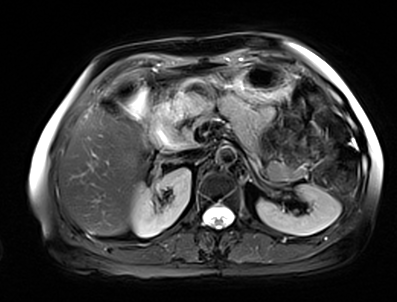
MRI of the liver, axial image.
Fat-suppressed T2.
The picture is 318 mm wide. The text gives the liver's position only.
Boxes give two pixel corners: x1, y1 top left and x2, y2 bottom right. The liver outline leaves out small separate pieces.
The liver lies within x1=62 y1=68 x2=150 y2=232.